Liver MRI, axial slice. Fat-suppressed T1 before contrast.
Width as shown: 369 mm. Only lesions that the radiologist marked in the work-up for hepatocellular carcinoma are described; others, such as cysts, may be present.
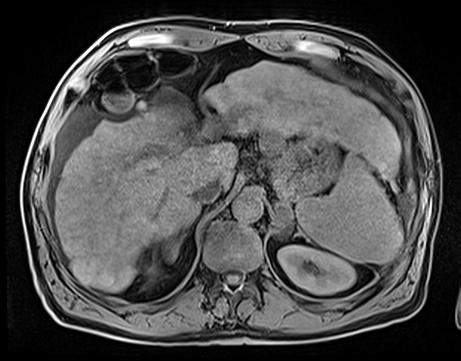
- Findings: There is a 16 mm nodule in segment 7. It is hyperintense on pre-contrast T1. It is cut away from its widest part here.
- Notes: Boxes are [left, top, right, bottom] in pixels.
- Position: Bounding box of the nodule: [102, 273, 113, 285].